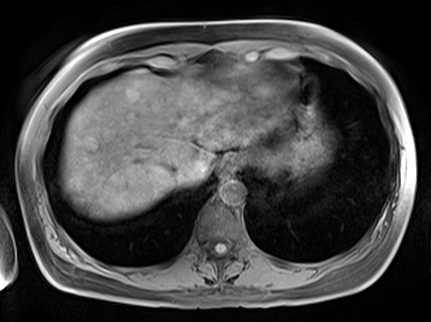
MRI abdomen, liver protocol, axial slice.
Unenhanced T1 fat-sat.
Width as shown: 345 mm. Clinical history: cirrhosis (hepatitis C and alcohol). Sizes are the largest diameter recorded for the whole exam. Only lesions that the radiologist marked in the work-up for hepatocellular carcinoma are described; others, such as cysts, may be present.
A lesion of 12 mm in segment 4 is seen. It has high signal on pre-contrast T1.
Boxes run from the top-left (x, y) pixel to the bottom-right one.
Bounding box of the lesion: (127, 90) to (139, 102).